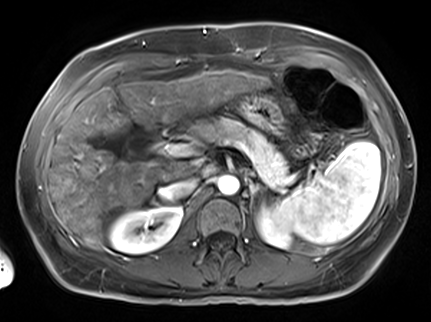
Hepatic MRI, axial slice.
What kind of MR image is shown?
T1 fat-sat after contrast, arterial phase.
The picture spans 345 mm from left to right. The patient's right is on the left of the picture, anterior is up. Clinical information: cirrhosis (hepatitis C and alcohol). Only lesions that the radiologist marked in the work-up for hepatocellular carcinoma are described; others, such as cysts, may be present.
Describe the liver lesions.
16 mm segment V lesion. It is hyperintense in the arterial phase.
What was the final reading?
On the whole exam it was read as LI-RADS category LR-3 (intermediate probability of malignancy). Recorded as a presumed dysplastic nodule; not diagnosed as HCC.